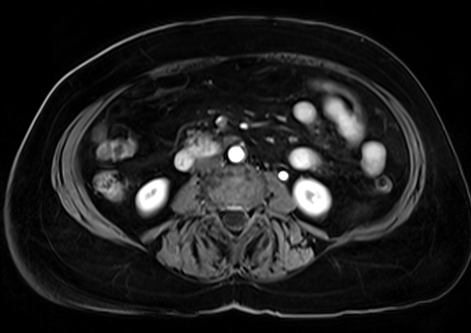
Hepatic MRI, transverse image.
Arterial phase T1 with fat suppression.
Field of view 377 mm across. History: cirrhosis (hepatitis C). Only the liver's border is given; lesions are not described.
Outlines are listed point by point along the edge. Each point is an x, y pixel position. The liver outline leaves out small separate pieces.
Liver outline: 102,125 107,128 106,133 103,138 96,138 96,130.